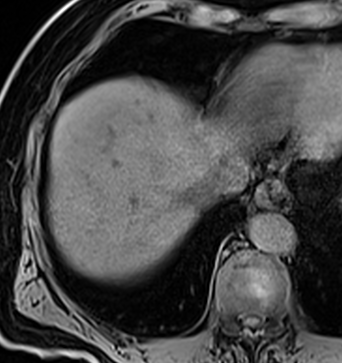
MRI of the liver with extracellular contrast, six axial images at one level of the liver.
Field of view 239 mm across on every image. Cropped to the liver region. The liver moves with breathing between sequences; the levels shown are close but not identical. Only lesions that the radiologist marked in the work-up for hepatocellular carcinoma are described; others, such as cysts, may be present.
Image 1 of 6: Unenhanced T1 fat-sat.
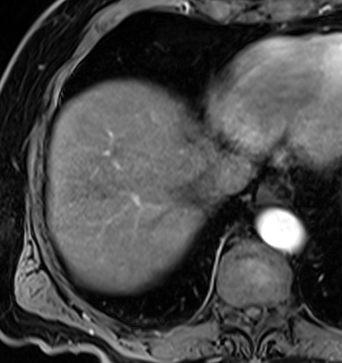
Image 2 of 6: Arterial phase T1 with fat suppression.
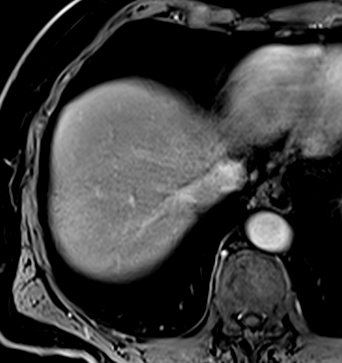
Image 3 of 6: T1 fat-sat after contrast, portal venous phase.
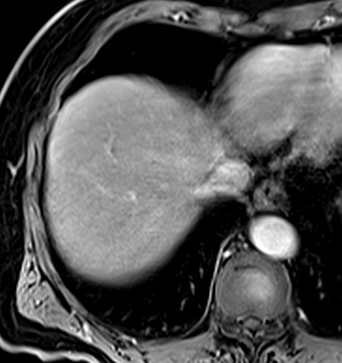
Image 4 of 6: T1 fat-sat after contrast, delayed phase.
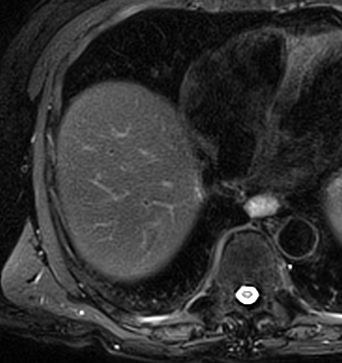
Image 5 of 6: Fat-suppressed T2.
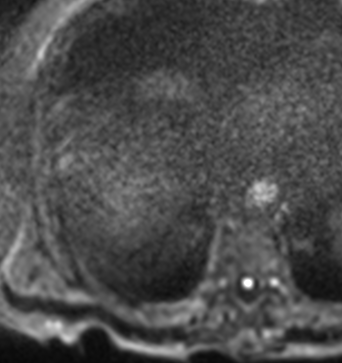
Image 6 of 6: DWI at high b-value, b800.
Impression: No HCC was found on this exam. Chronic liver disease without cirrhosis.